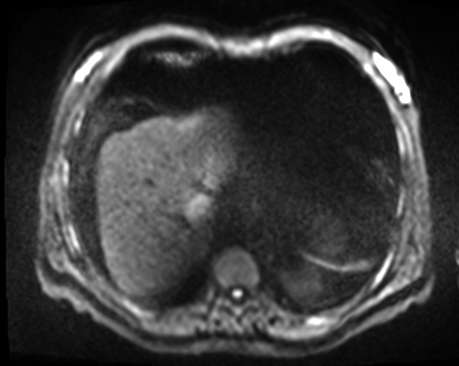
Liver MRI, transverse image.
Diffusion-weighted, high b-value, b800.
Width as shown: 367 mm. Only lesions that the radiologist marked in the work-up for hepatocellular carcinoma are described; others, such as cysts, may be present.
2.8 cm lesion in segment 8. It is brighter than the liver on high b-value diffusion. This slice passes off its center.
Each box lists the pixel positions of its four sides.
Position of the lesion: left=187, top=198, right=207, bottom=225. On the whole exam it was read as LR-5 (definitely HCC). Biopsy showed hepatocellular carcinoma.